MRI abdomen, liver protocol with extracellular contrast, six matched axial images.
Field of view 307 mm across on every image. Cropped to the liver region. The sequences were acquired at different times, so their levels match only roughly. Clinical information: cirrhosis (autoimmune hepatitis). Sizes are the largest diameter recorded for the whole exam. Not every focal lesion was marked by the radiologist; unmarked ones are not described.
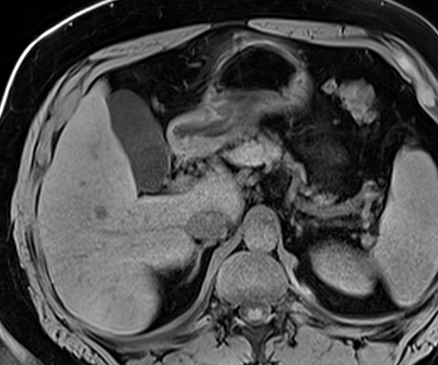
Image 1: Unenhanced T1 fat-sat.
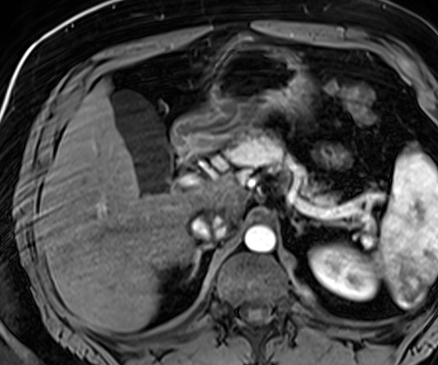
Image 2: First of three arterial acquisitions.
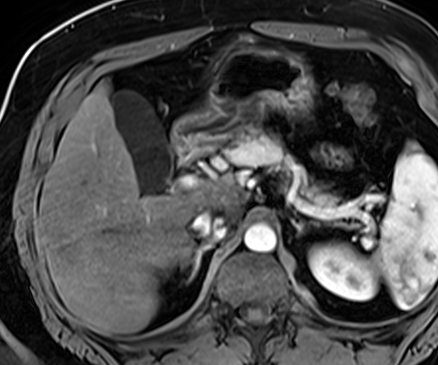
Image 3: Arterial phase, second of three in one breath-hold.
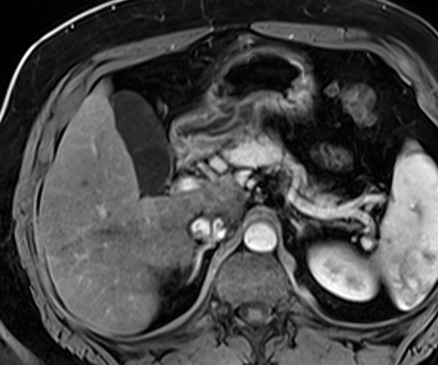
Image 4: Third of three arterial acquisitions.
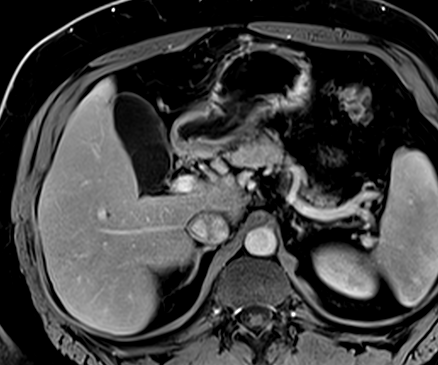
Image 5: Fat-suppressed T1, portal venous phase.
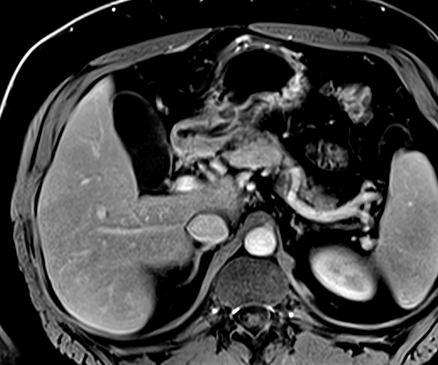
Image 6: Delayed phase T1 with fat suppression.
Summary: No hepatocellular carcinoma was diagnosed in this patient.